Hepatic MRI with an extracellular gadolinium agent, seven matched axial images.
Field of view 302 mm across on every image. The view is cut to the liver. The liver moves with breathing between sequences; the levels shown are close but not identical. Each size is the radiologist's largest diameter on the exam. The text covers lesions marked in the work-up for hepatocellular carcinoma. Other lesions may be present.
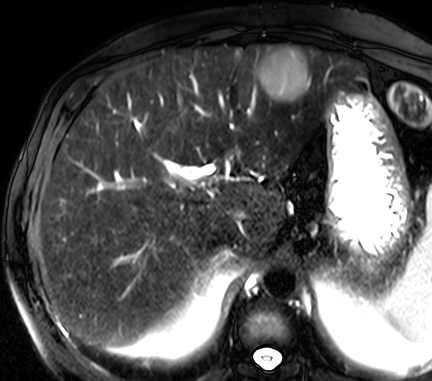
(1/7) T2 fat-sat. A lesion of 42 mm in segment 3 is brighter than the liver on T2.
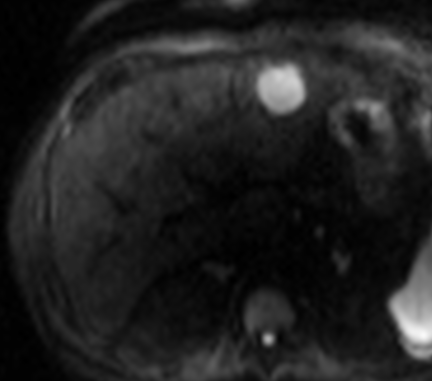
(2/7) Diffusion-weighted, high b-value (b = 800 s/mm²). The lesion is much brighter than the liver on high b-value diffusion.
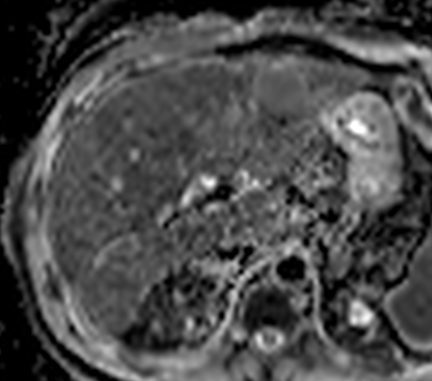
(3/7) ADC map. The lesion can be seen on the ADC map.
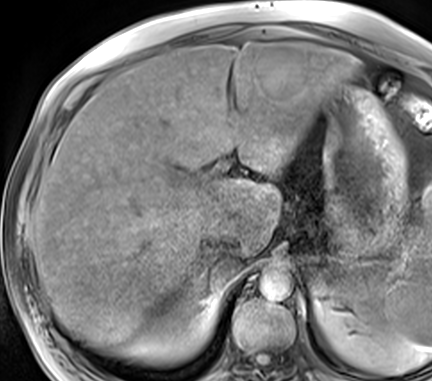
(4/7) Pre-contrast T1 with fat suppression. The lesion has nearly the same signal as the liver on pre-contrast T1.
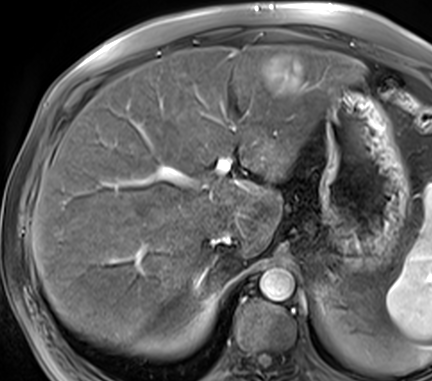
(5/7) Fat-suppressed T1, arterial phase. The lesion shows arterial phase hyperenhancement.
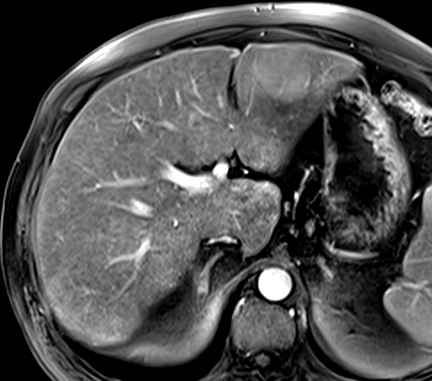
(6/7) Fat-suppressed T1, portal venous phase. The lesion is brighter than the liver in the portal venous phase.
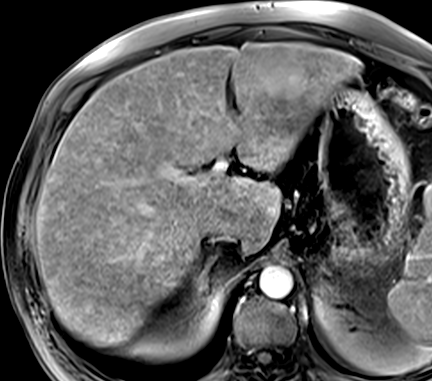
(7/7) Fat-suppressed T1, delayed phase. The lesion has nearly the same signal as the liver in the delayed phase.
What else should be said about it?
The radiologist also recorded an enhancing capsule. Washout was recorded for this lesion and is subtle at most on these images.
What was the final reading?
42 mm lesion in segment 3. LI-RADS category LR-5 (definitely HCC). Diagnosed as hepatocellular carcinoma on imaging.